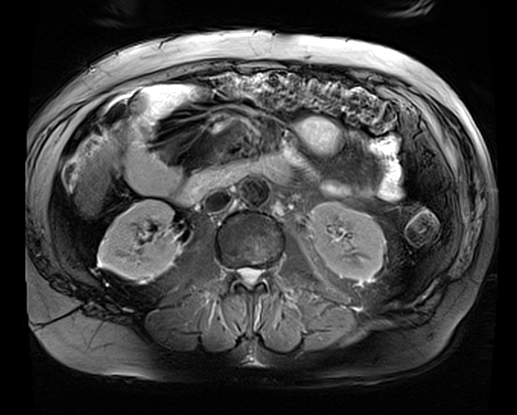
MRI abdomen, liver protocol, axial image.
T2 fat-sat.
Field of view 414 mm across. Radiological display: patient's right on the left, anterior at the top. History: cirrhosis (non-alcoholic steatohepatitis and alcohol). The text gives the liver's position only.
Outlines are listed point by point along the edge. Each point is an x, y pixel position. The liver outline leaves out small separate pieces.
The liver's border passes through 97,157 103,157 105,159 108,174 108,186 100,202 99,210 87,211 79,205 79,192 86,176 86,171.